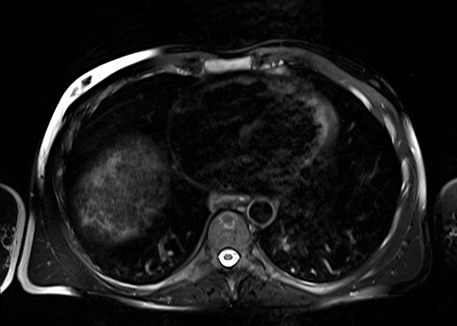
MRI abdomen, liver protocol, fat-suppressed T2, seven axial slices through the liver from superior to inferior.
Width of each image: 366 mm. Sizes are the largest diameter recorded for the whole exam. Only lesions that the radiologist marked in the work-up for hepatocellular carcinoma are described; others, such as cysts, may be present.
1.
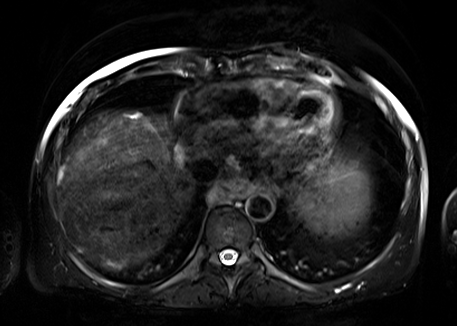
2.
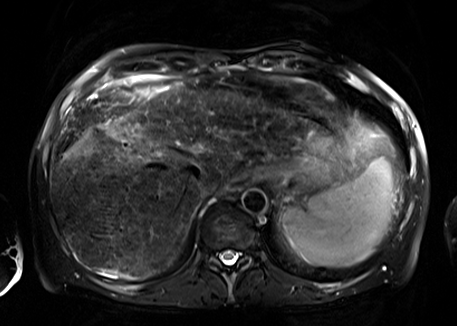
3.
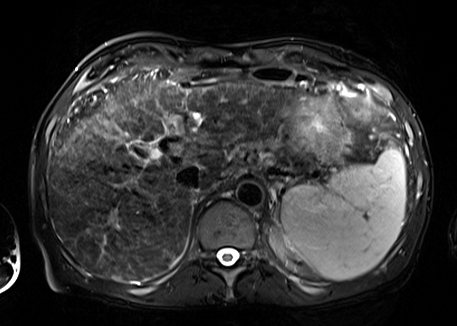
4.
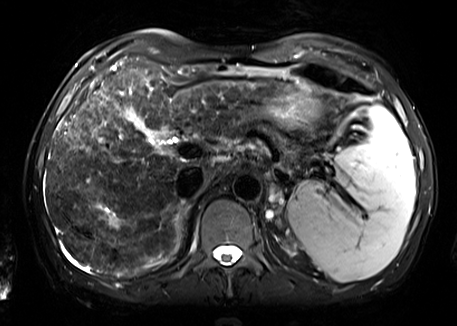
5.
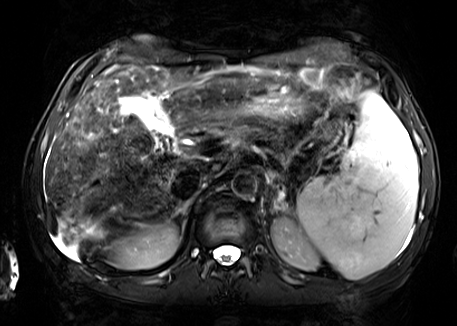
6.
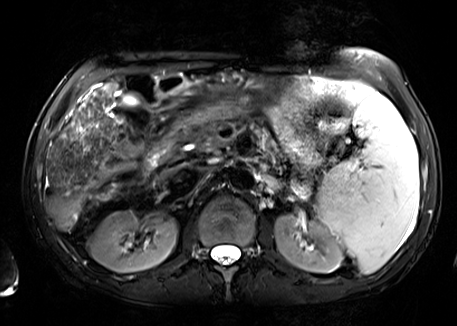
7.
Summary: No hepatocellular carcinoma was diagnosed in this patient. The liver is cirrhotic.